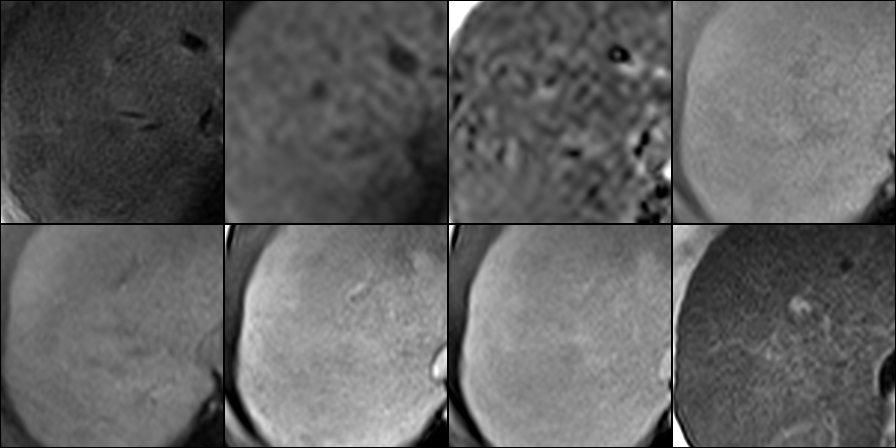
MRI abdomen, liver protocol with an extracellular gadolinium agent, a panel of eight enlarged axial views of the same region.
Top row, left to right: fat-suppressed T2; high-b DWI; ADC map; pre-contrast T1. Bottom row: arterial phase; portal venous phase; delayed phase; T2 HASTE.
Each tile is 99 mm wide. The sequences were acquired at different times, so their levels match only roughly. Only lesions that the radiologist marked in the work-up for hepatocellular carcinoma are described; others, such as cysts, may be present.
There is an observation of 1.5 cm in segment VII. It has nearly the same signal as the liver on T2. It is about isointense to the liver on pre-contrast T1. It has nearly the same signal as the liver in the arterial phase. It is about isointense to the liver in the portal venous phase. It is darker than the liver in the delayed phase (washout). It is not visible on high b-value diffusion or on the ADC map. An enhancing capsule in the delayed phase was recorded for this lesion. Arterial phase hyperenhancement was recorded for this lesion but is not obvious on these views. No restricted diffusion is seen.
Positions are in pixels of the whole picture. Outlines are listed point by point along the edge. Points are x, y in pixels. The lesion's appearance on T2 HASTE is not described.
Outline of the observation on the delayed phase tile: 566,341 579,351 578,364 562,363 559,348. Major features: arterial phase hyperenhancement, washout and an enhancing capsule. LI-RADS category LR-5 (definitely HCC). Biopsy: moderately differentiated hepatocellular carcinoma.